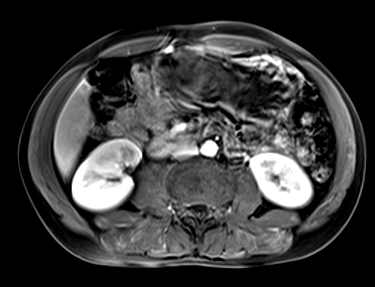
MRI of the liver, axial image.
Fat-suppressed T1, portal venous phase.
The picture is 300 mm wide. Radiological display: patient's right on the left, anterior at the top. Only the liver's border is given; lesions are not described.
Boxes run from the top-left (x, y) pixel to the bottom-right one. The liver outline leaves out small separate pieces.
Bounding box of the liver: (52, 81) to (92, 181).